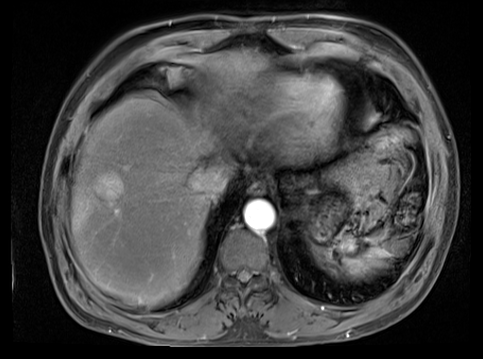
MRI of the liver, axial slice.
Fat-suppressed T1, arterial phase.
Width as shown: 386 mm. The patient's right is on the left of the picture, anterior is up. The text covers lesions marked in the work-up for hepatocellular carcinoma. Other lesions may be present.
- Findings: There is a 37 mm segment 8 observation. It is hyperenhancing in the arterial phase. It is cut away from its widest part here.
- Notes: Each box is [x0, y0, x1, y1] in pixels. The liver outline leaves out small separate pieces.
- Position: The observation lies within [95, 172, 122, 200].
- Impression: With all sequences, the radiologist's category is LI-RADS LR-5. Biopsy: moderately differentiated hepatocellular carcinoma.
Bounding box of the liver: [75, 101, 214, 301].